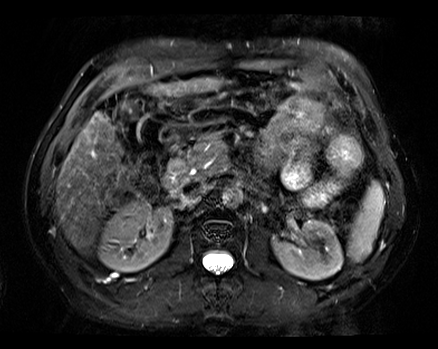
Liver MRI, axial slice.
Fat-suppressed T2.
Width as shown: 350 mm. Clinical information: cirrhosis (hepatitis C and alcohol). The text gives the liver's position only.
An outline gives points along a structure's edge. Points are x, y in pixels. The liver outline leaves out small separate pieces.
Liver outline: 98,115 104,117 110,126 113,137 120,149 120,154 116,158 115,162 121,167 131,169 131,175 129,185 119,193 114,202 108,203 100,211 97,229 93,237 88,243 80,248 72,242 66,233 61,220 60,185 65,163 74,152 79,138 94,123. A separate part of the liver in this plane: 204,79 219,79 225,81 205,89 195,91 148,91 153,86 170,86 185,81.